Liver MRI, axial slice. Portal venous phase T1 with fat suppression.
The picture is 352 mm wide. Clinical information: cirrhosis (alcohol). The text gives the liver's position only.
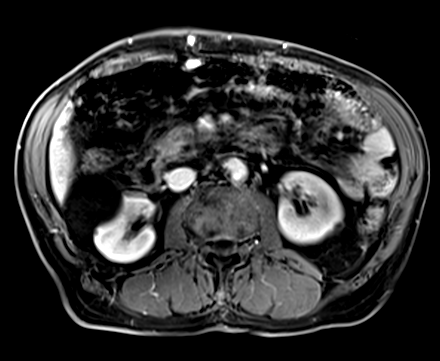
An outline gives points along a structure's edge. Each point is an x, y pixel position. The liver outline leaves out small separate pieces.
The liver's border passes through (62, 108) (67, 110) (67, 123) (73, 132) (82, 140) (88, 157) (88, 162) (86, 165) (86, 172) (70, 188) (62, 200) (59, 200) (50, 182) (49, 160) (50, 141) (53, 129).